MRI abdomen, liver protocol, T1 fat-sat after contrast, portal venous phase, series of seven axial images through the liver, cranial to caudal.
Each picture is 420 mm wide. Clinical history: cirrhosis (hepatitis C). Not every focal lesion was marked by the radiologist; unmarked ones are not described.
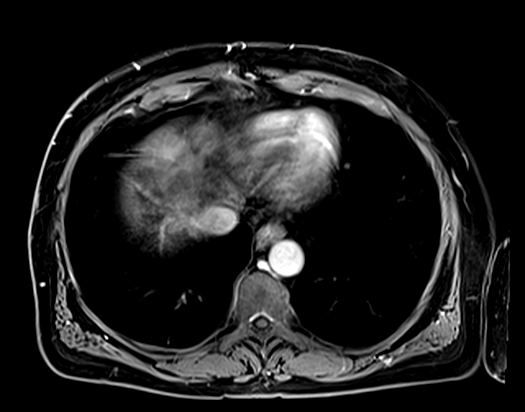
Image 1 of 7
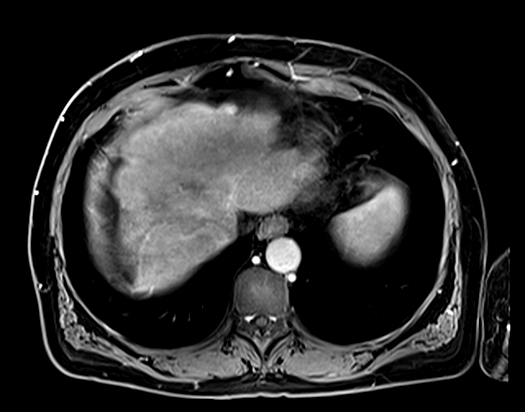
Image 2 of 7
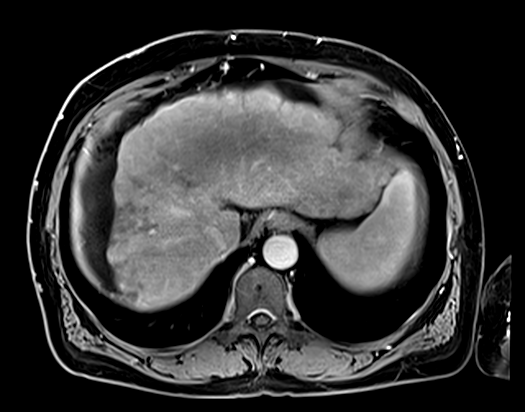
Image 3 of 7
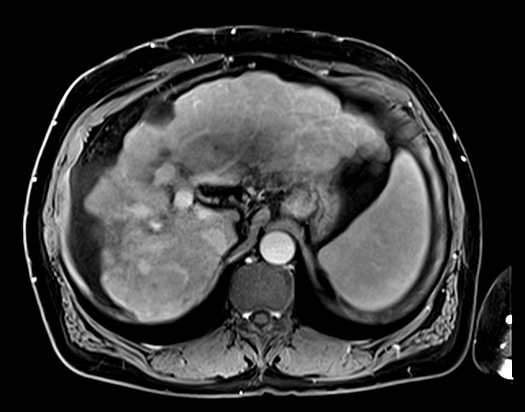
Image 4 of 7
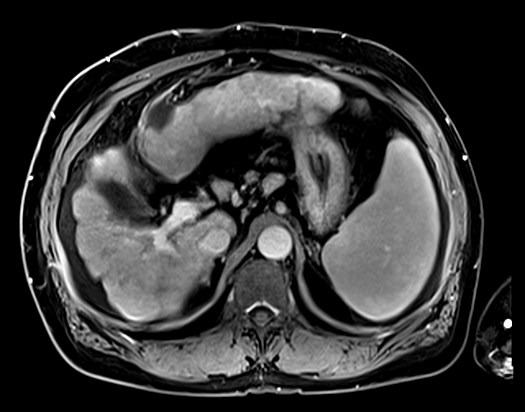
Image 5 of 7
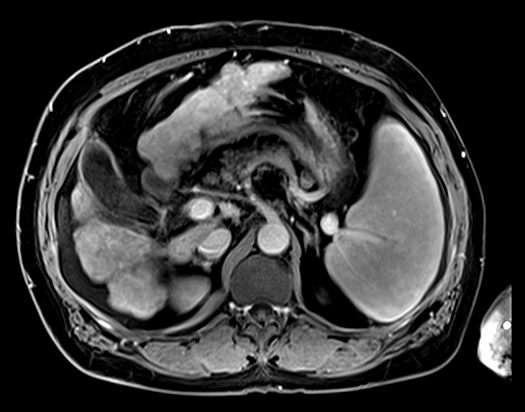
Image 6 of 7
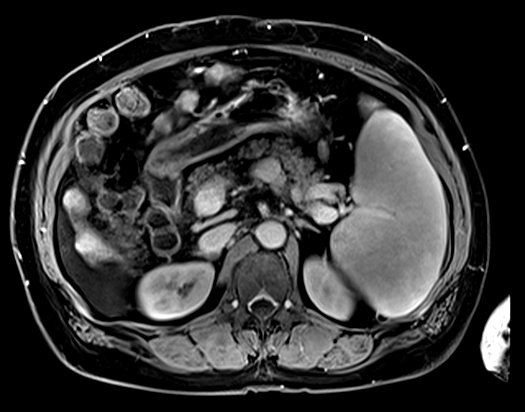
Image 7 of 7
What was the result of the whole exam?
This patient had no HCC.